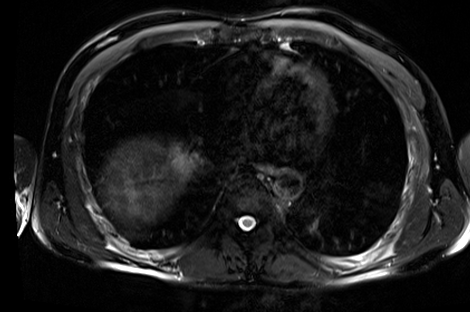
Hepatic MRI, fat-suppressed T2, series of seven axial images through the liver, cranial to caudal.
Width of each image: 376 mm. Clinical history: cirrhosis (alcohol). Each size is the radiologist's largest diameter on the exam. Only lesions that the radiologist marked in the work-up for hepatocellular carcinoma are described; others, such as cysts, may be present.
Image 1 of 7
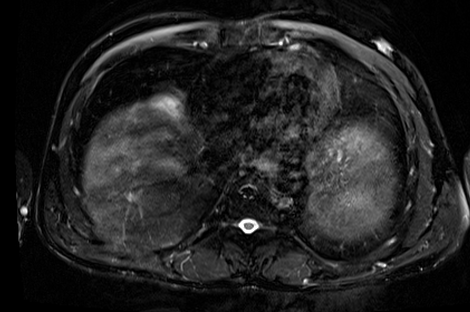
Image 2 of 7
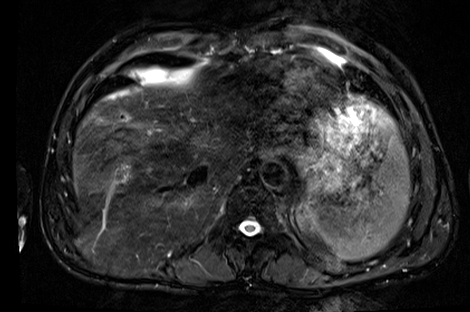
Image 3 of 7
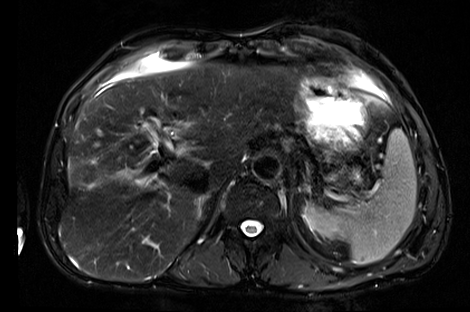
Image 4 of 7
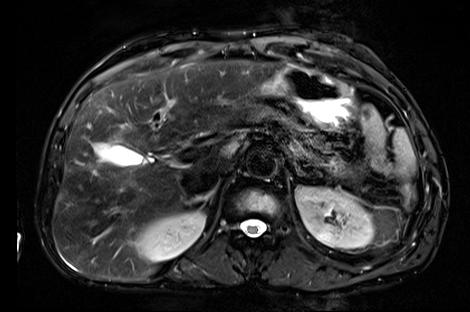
Image 5 of 7
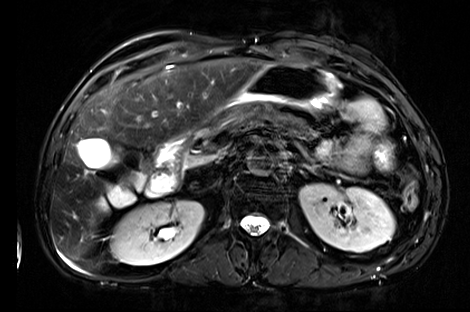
Image 6 of 7
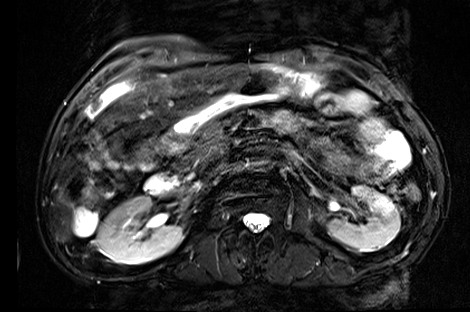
Image 7 of 7
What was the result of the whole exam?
This patient had no HCC.